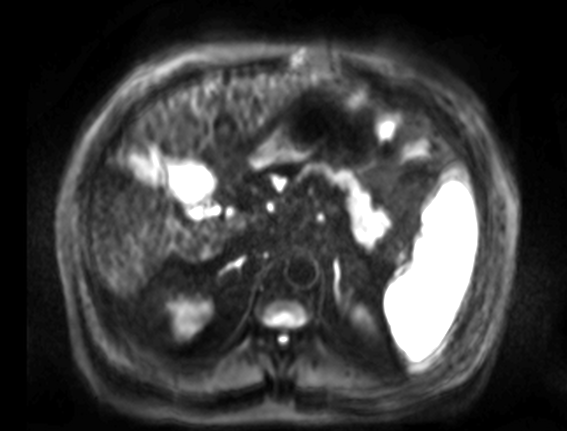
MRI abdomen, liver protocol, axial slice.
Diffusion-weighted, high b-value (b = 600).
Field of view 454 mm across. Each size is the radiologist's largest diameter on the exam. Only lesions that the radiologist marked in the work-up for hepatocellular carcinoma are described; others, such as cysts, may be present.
- Findings: 48 mm lesion in segment 5. It is much brighter than the liver on high b-value diffusion.
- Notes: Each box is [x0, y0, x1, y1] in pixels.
- Position: The lesion lies within [118, 143, 163, 187].
- Impression: With all sequences, the radiologist's category is LI-RADS category LR-5 (definitely HCC). Biopsy: well differentiated hepatocellular carcinoma.